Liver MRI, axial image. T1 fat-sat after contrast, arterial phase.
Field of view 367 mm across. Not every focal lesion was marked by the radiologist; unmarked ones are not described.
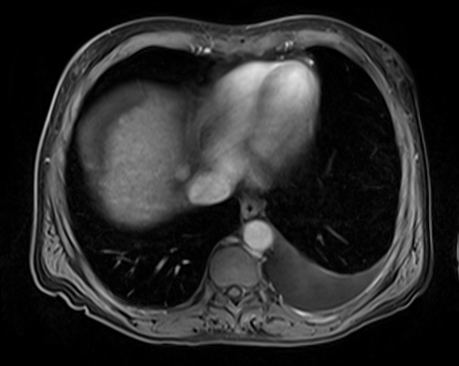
This image shows a 16 mm segment VIII lesion. It is brighter than the liver in the arterial phase.
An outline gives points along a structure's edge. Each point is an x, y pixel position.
The outline of the lesion runs through 181,166 186,166 187,168 187,175 184,179 176,176 176,171. With all sequences, the radiologist's category is LI-RADS category LR-5 (definitely HCC). HCC by imaging criteria.